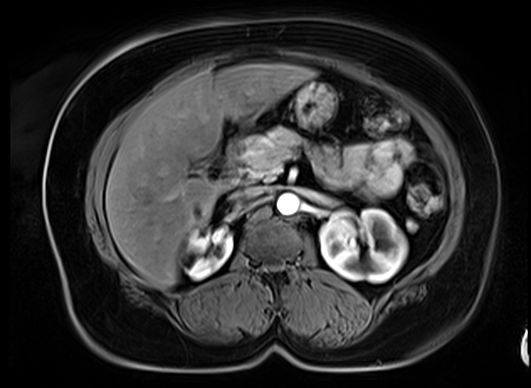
Liver MRI, axial image.
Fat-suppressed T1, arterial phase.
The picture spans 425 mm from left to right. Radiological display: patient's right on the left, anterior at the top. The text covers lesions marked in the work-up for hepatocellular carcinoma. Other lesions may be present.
{"findings": "30 mm mass in segment VII. It is darker than the liver in the arterial phase. This slice passes off its center. The radiologist also recorded arterial phase hyperenhancement, which is hard to see on this image.",
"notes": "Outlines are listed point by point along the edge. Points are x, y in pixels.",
"position": "The outline of the mass runs through 194,198 198,198 206,202 211,207 209,217 204,224 195,224 193,222 192,203.", "impression": "On the whole exam it was read as LI-RADS LR-5. Biopsy: well differentiated hepatocellular carcinoma."}